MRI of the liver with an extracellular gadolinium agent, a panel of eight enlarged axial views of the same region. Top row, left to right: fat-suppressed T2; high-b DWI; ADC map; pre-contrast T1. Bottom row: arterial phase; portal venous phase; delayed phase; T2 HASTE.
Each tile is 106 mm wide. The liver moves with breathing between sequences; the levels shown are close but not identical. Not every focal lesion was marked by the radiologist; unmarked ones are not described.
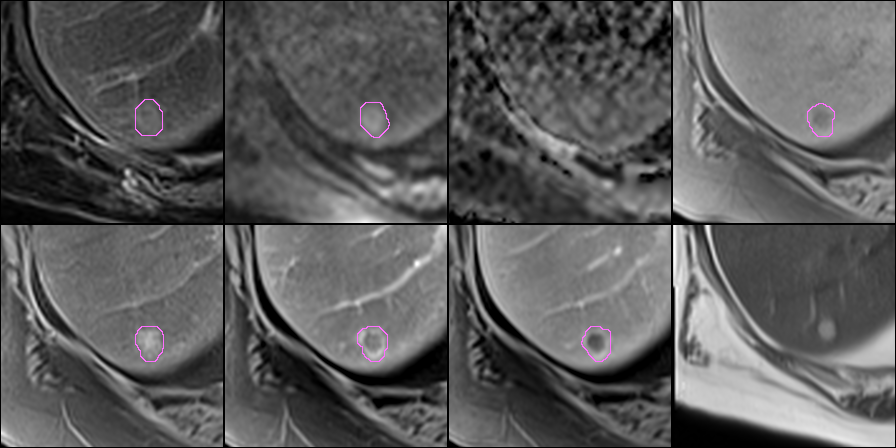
Reading: This image shows a lesion of 16 mm in segment VII. It is brighter than the liver on T2. It has high signal on high b-value diffusion. It is visible on pre-contrast T1. It shows arterial phase hyperenhancement. It has nearly the same signal as the liver in the portal venous phase and is bordered by an enhancing capsule. It washes out in the delayed phase. It has no correlate on the ADC map.
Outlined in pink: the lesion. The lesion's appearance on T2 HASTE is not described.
Conclusion: Lesion of 16 mm in segment VII. Major features: arterial phase hyperenhancement, washout and an enhancing capsule. Also recorded: fat in the lesion. LR-5 (definitely HCC). Diagnosed as hepatocellular carcinoma on imaging.